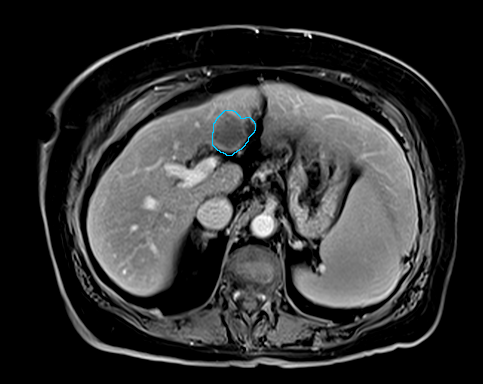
Liver MRI, axial image.
Portal venous phase T1 with fat suppression.
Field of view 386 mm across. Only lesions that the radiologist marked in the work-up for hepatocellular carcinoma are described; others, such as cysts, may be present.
A 4.4 cm lesion in segment 4 is seen. It washes out in the portal venous phase. An enhancing capsule in the portal venous phase was recorded for this lesion.
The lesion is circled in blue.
On the whole exam it was read as LI-RADS LR-5. HCC by imaging criteria.